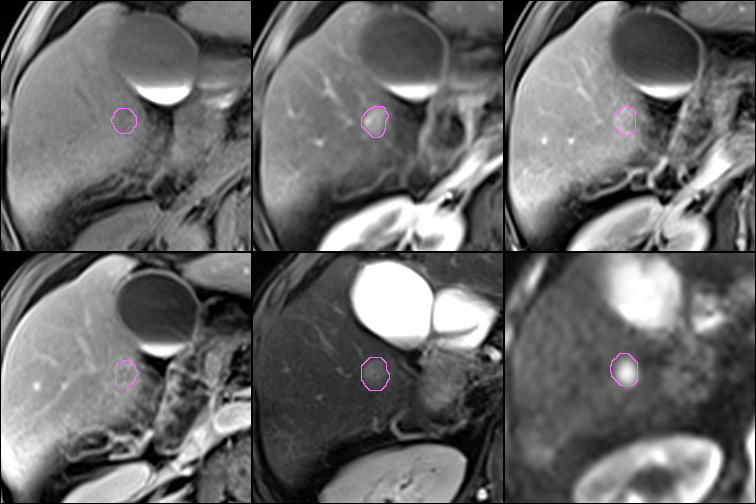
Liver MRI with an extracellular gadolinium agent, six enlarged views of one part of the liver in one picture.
Tiles from left to right. Upper row: pre-contrast T1; arterial phase; portal venous phase. Lower row: delayed phase; fat-suppressed T2; high-b DWI.
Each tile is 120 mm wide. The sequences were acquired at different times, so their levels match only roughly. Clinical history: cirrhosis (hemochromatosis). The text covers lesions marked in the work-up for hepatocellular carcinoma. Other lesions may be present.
Reading: An observation of 1.5 cm in segment 5 is seen. It is hypointense on pre-contrast T1. It shows arterial phase hyperenhancement. It shows no washout in the portal venous phase and has no enhancing capsule. It is about isointense to the liver in the delayed phase. It has high signal on T2. It is markedly hyperintense on high b-value diffusion.
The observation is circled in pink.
Conclusion: 1.5 cm observation in segment 5. Major LI-RADS features recorded: arterial phase hyperenhancement. LI-RADS LR-4. The major features alone give LR-3; ancillary features allow a step up to LR-4. Tissue diagnosis: moderately differentiated HCC.